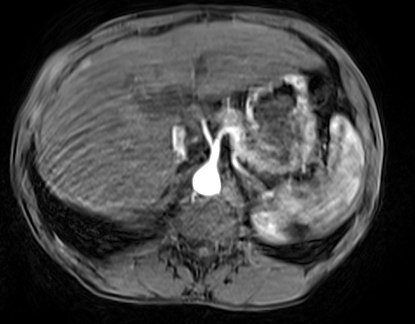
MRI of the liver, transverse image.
Fat-suppressed T1, arterial phase.
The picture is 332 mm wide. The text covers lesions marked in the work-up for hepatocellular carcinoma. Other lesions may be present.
- Findings: Observation of 11 mm in segment V. It shows arterial phase hyperenhancement.
- Impression: With all sequences, the radiologist's category is LI-RADS category LR-5 (definitely HCC). HCC by imaging criteria.